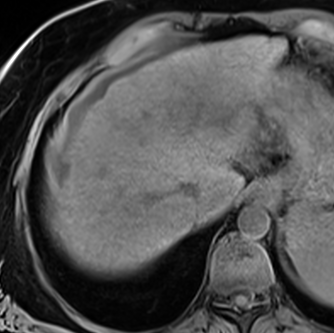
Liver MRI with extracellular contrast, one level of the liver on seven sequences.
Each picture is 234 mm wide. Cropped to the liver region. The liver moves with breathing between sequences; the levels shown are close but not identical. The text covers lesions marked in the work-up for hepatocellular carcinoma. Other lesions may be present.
1. Fat-suppressed T1 before contrast.
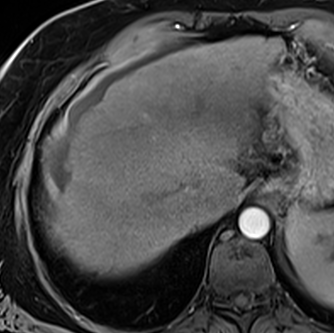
2. Arterial phase T1 with fat suppression.
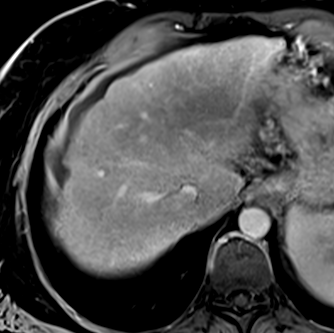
3. Fat-suppressed T1, portal venous phase.
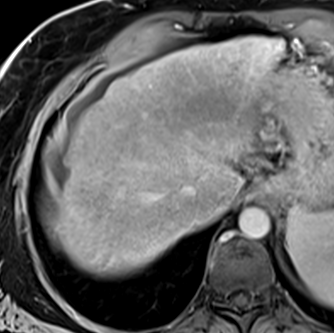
4. Delayed phase T1 with fat suppression.
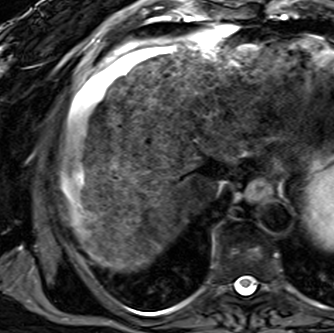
5. T2 with fat suppression.
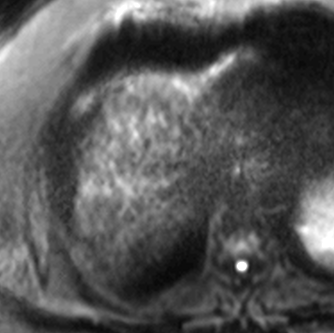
6. DWI at high b-value (b = 800).
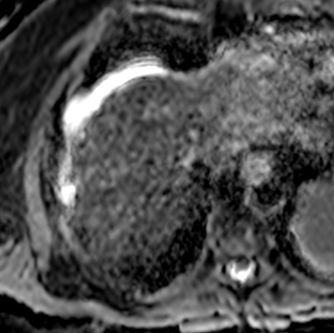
7. ADC map.
Impression: No HCC was found on this exam. Known cirrhosis.